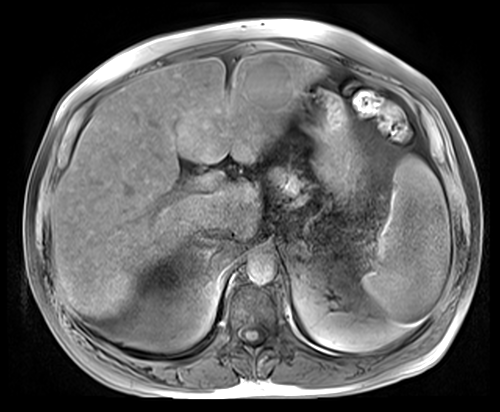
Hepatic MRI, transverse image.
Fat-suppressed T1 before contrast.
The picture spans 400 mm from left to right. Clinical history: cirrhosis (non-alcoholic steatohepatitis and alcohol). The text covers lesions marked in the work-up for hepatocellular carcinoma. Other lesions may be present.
A 42 mm lesion in segment III is seen. It has nearly the same signal as the liver on pre-contrast T1.
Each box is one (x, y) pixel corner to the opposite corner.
The lesion lies within (245, 63) to (292, 109). With all sequences, the radiologist's category is LI-RADS category LR-5 (definitely HCC). HCC by imaging criteria.